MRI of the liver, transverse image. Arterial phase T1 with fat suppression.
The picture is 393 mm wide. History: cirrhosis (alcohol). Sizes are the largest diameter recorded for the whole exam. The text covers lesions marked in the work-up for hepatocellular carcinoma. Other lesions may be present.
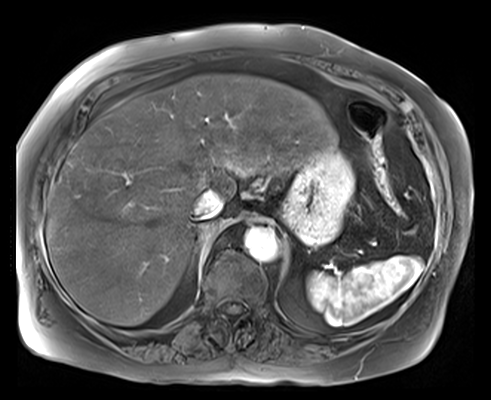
There is a 1.2 cm lesion in segment VI. It has nearly the same signal as the liver in the arterial phase. It is cut away from its widest part here. Arterial phase hyperenhancement was recorded for this lesion but is not obvious on this image.
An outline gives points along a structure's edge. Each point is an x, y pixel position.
The outline of the lesion runs through (179, 245) (183, 245) (184, 249) (178, 251) (177, 249). With all sequences, the radiologist's category is LR-5, definitely HCC. HCC by imaging criteria.